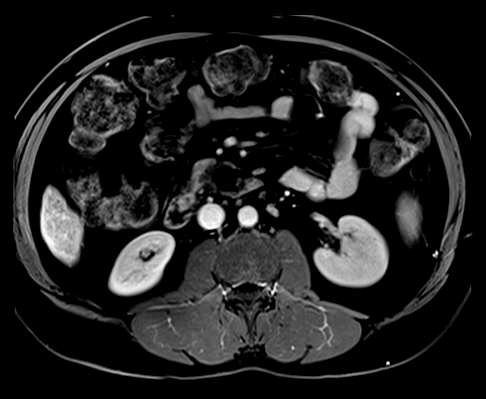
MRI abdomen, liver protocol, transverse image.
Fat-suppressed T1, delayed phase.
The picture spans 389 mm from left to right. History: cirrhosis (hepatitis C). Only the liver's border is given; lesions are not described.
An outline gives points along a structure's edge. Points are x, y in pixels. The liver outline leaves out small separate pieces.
The outline of the liver runs through (49, 191) (54, 194) (67, 213) (74, 218) (80, 226) (79, 243) (77, 245) (77, 250) (71, 259) (55, 250) (52, 247) (49, 238) (44, 233) (43, 209) (46, 204) (46, 194).